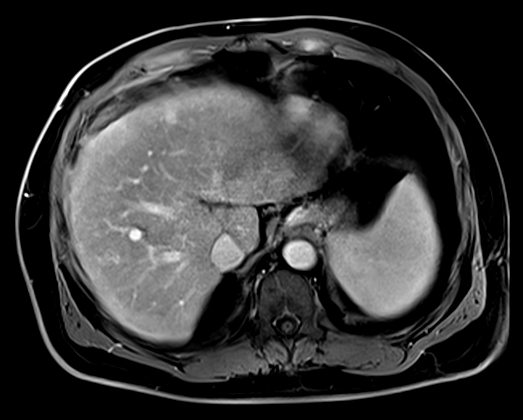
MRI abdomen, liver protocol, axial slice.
Fat-suppressed T1, portal venous phase.
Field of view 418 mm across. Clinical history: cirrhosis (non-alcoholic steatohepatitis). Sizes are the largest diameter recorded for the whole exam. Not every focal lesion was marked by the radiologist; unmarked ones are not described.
Observation in segment 2. It remains hyperintense to the liver in the portal venous phase without washout and has no enhancing capsule. It is cut away from its widest part here.
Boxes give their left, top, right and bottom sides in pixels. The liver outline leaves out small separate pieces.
The observation lies within left=164, top=111, right=174, bottom=124.
The liver lies within left=66, top=90, right=294, bottom=337.